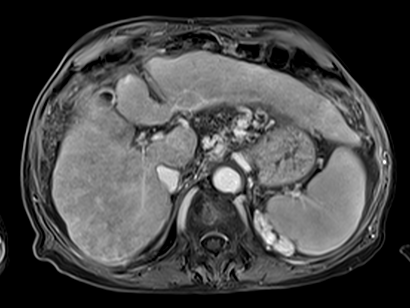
MRI abdomen, liver protocol, axial slice.
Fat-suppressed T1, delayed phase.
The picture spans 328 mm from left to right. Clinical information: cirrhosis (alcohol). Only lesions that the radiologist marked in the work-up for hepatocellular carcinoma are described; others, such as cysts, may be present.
{"findings": "A 13 mm segment 7 lesion is seen. It is partly darker than the liver in the delayed phase (subtle washout).",
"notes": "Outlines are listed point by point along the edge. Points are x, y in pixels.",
"position": "The outline of the lesion runs through 90,218 96,218 99,221 99,224 95,227 87,226 87,221.", "impression": "Reading of the full exam: LR-5, definitely HCC. Biopsy: moderately differentiated hepatocellular carcinoma."}